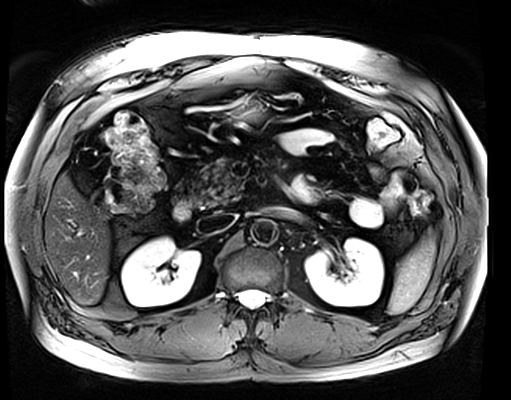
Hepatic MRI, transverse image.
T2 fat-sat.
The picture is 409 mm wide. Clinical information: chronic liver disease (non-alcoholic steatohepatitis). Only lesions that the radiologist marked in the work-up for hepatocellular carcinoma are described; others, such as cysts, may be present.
No HCC was found on this exam.
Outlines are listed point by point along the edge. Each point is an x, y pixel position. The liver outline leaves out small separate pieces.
The liver's border passes through (62, 176) (67, 176) (69, 185) (83, 203) (91, 207) (102, 218) (108, 240) (108, 264) (106, 267) (105, 281) (100, 290) (99, 296) (95, 300) (86, 304) (75, 298) (62, 282) (48, 248) (48, 212).